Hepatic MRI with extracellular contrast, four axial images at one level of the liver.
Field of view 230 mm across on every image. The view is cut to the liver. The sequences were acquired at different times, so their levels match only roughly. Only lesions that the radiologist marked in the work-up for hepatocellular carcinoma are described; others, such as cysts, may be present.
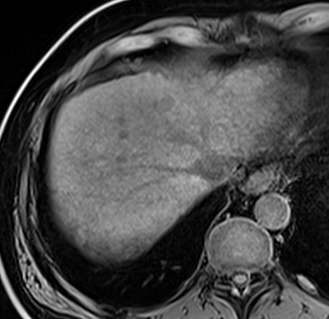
Image 1 of 4: Fat-suppressed T1 before contrast. A 9 mm segment 8 observation is mildly hyperintense on pre-contrast T1.
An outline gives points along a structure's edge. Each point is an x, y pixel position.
The outline of the observation in segment 8 runs through (98, 145) (103, 145) (102, 152) (98, 151).
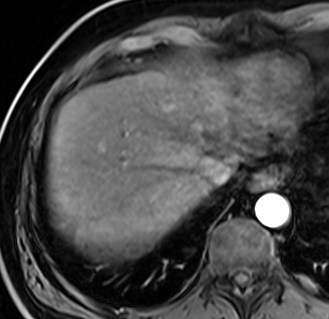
Image 2 of 4: Arterial phase T1 with fat suppression. The observation in segment 8 is hyperintense in the arterial phase. The outline of the observation in segment 8 runs through (101, 141) (105, 144) (104, 152) (101, 152) (98, 149) (98, 144).
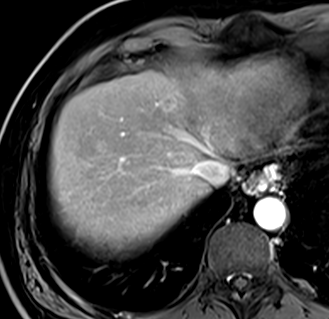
Image 3 of 4: Fat-suppressed T1, portal venous phase. The observation in segment 8 shows no washout in the portal venous phase and shows no capsule. The outline of the observation in segment 8 runs through (98, 141) (103, 141) (107, 145) (107, 148) (103, 152) (96, 147).
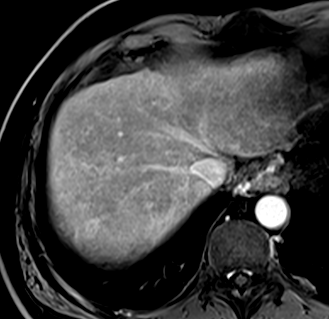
Image 4 of 4: T1 fat-sat after contrast, delayed phase. The observation in segment 8 cannot be told from the liver in the delayed phase.
Impression: Observation of 9 mm in segment 8. Major LI-RADS features recorded: arterial phase hyperenhancement. LI-RADS category LR-3 (intermediate probability of malignancy). The radiologist's working diagnosis was a dysplastic nodule. Also in view: a 1.2 cm observation in segment 4 (LR-5, HCC by imaging).